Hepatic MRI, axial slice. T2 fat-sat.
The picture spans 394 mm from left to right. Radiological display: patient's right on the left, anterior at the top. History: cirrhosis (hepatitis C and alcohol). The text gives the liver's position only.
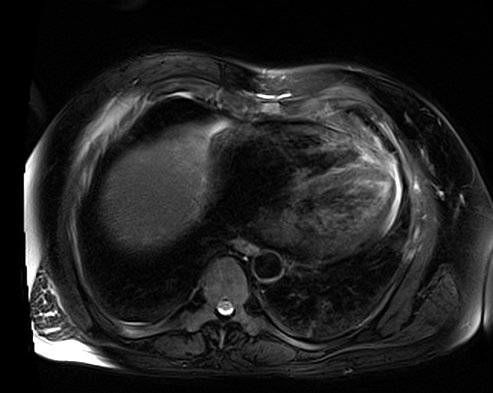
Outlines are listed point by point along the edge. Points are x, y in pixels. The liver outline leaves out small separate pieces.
The liver's border passes through (214, 117) (223, 117) (228, 122) (221, 128) (212, 132) (207, 137) (203, 146) (204, 162) (206, 164) (207, 190) (209, 192) (209, 200) (207, 202) (207, 209) (204, 215) (184, 233) (178, 235) (171, 242) (161, 247) (151, 248) (149, 250) (131, 250) (112, 239) (103, 223) (102, 197) (106, 181) (120, 159) (135, 147) (144, 146) (155, 141) (164, 132) (170, 129) (201, 123).